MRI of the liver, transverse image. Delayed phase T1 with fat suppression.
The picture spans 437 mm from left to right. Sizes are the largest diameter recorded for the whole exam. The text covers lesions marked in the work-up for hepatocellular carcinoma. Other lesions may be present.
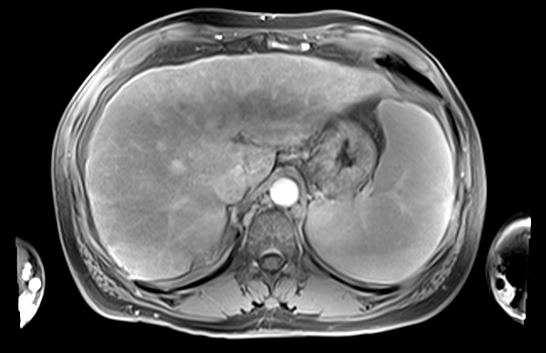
FINDINGS: There is a lesion of 13 mm in segment VII. It has nearly the same signal as the liver in the delayed phase and is bordered by an enhancing capsule. The radiologist also recorded washout in the delayed phase, which is at most subtle on this image. 12 mm segment IV lesion. It washes out in the delayed phase. The radiologist also recorded an enhancing capsule in the delayed phase.
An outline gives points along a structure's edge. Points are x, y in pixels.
Outline of the lesion in segment VII: 112,235 118,239 118,243 115,246 108,244 108,239. Outline of the lesion in segment IV: 182,101 187,104 187,110 185,112 182,112 178,108 178,103.
IMPRESSION: Whole exam. The lesion in segment VII: LR-5, HCC by imaging. The lesion in segment IV: LR-5, HCC by imaging.